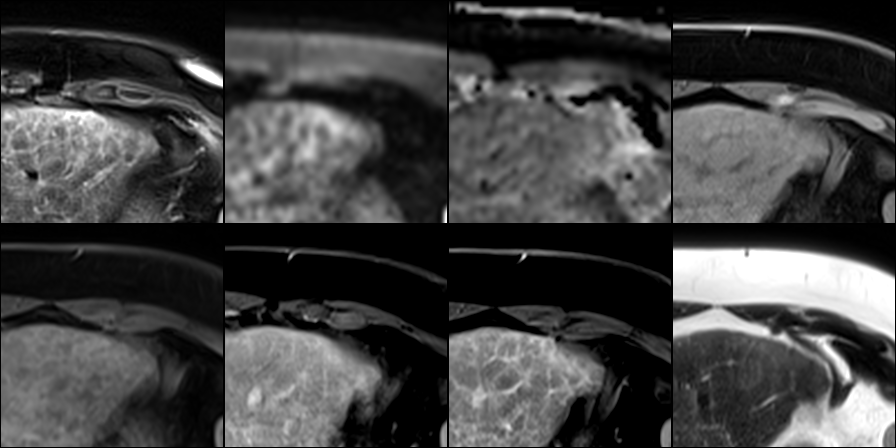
MRI of the liver with extracellular contrast, a panel of eight enlarged axial views of the same region.
Tiles from left to right. Upper row: fat-suppressed T2; high-b DWI; ADC map; pre-contrast T1. Lower row: early post-contrast T1; portal venous phase; delayed phase; T2 HASTE.
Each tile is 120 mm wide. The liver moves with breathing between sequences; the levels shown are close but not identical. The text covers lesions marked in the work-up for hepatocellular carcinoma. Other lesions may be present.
Conclusion: No hepatocellular carcinoma was diagnosed in this patient. Background: cirrhosis.